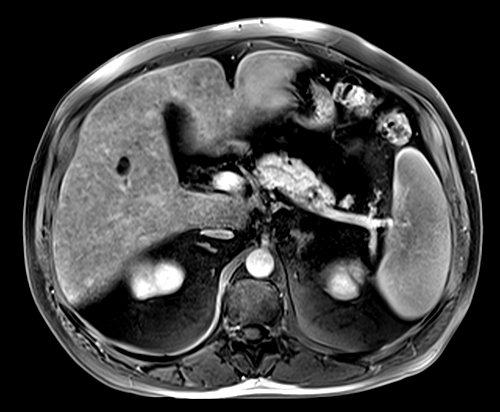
Hepatic MRI, axial slice.
T1 fat-sat after contrast, delayed phase.
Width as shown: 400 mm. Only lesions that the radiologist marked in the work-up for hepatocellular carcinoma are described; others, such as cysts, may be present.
FINDINGS: There is a 4.2 cm observation in segment III. It is about isointense to the liver in the delayed phase. This slice passes off its center. The radiologist also recorded an enhancing capsule in the delayed phase. Washout in the delayed phase was recorded for this lesion and is subtle at most on this image.
Impression: On the whole exam it was read as LR-5 (definitely HCC). Diagnosed as hepatocellular carcinoma on imaging.